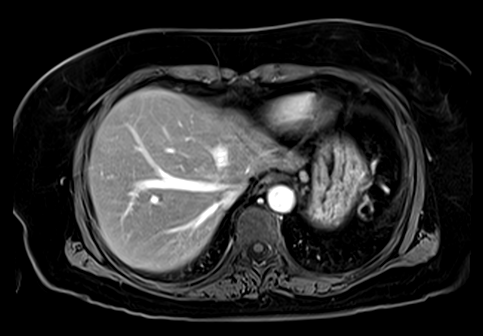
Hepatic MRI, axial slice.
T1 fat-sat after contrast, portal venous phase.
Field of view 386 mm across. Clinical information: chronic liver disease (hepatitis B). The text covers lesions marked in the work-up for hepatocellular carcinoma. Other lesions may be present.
- Impression: This patient had no HCC.
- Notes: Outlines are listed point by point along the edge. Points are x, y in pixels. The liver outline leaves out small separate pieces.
The outline of the liver runs through 140,89 165,90 178,96 191,99 206,108 222,112 232,112 251,129 263,135 271,142 286,151 292,152 299,158 306,160 293,170 282,168 280,166 266,166 261,171 248,178 245,188 222,190 218,194 221,214 208,239 191,260 173,269 147,269 122,260 108,242 102,231 90,188 90,160 92,158 93,147 99,129 114,105.